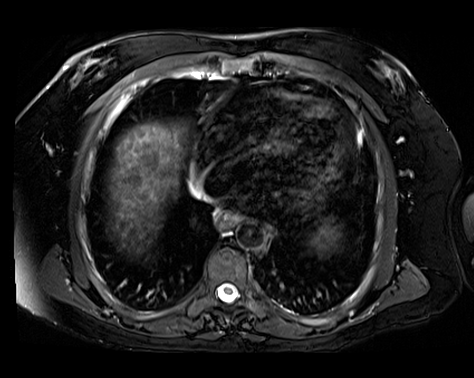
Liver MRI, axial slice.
Fat-suppressed T2.
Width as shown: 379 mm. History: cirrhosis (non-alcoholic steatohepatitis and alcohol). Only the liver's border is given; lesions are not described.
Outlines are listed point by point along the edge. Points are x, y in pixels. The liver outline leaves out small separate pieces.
The liver's border passes through 181,124 186,124 183,144 181,146 178,178 169,196 160,228 142,249 132,247 126,241 120,230 118,201 114,188 114,171 118,149 125,137 144,127.